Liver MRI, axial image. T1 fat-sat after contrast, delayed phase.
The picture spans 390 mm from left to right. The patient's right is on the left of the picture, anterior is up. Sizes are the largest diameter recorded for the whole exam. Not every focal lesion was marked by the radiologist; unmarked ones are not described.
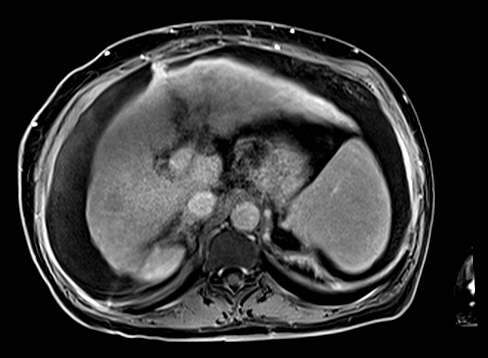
1.5 cm nodule in segment 6. It is darker than the liver in the delayed phase (washout) and shows no capsule. This image shows a 1.8 cm nodule in segment 3. It washes out in the delayed phase. It is cut away from its widest part here. Whole exam. The nodule in segment 6: LR-5, HCC by imaging. The nodule in segment 3: LR-5, HCC by imaging.